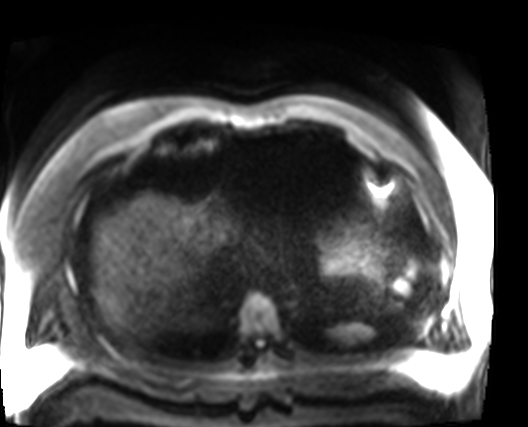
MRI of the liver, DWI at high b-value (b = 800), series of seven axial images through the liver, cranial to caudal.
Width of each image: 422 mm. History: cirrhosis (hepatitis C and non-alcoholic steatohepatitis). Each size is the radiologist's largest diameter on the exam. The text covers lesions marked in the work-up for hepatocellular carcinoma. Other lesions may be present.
(1/7)
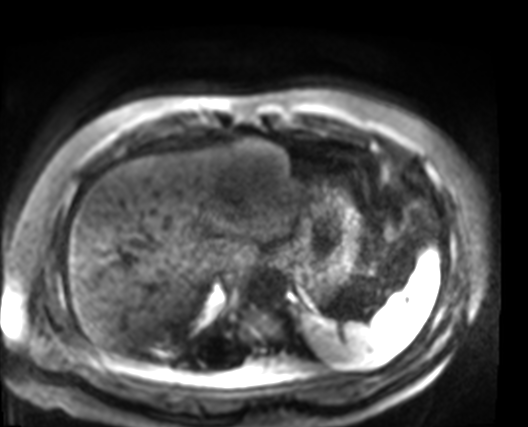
(2/7)
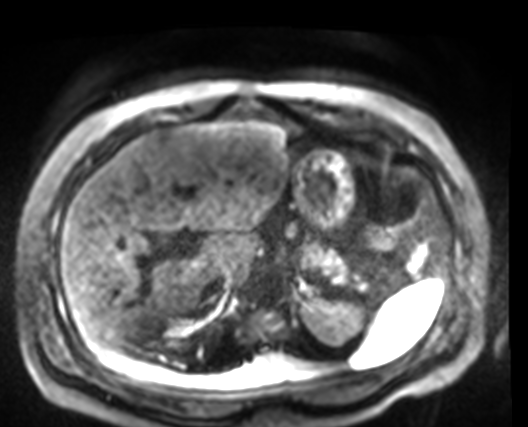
(3/7)
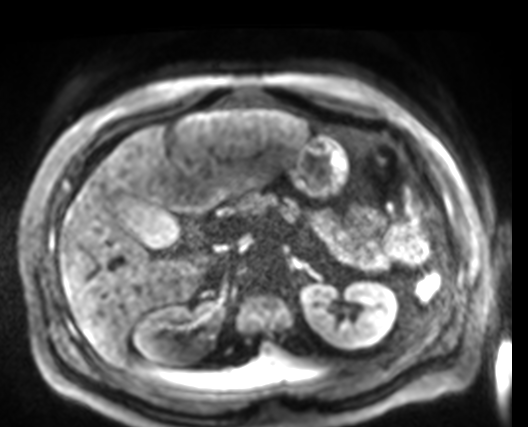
(4/7)
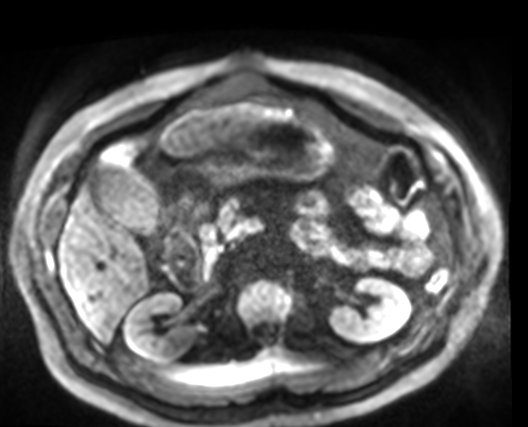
(5/7)
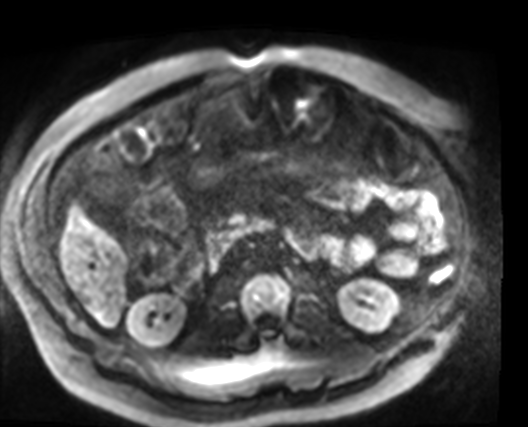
(6/7)
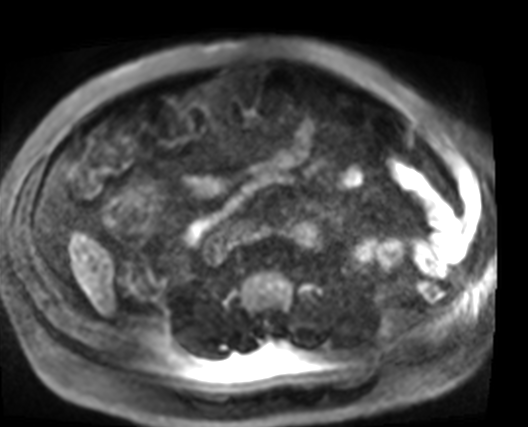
(7/7)
IMPRESSION: This patient had no HCC.